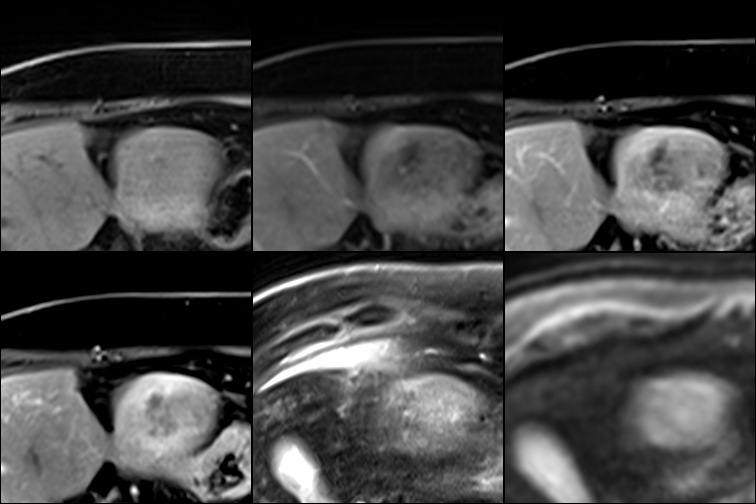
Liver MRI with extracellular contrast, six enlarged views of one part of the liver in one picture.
Top row, left to right: pre-contrast T1; arterial phase; portal venous phase. Bottom row: delayed phase; fat-suppressed T2; high-b DWI.
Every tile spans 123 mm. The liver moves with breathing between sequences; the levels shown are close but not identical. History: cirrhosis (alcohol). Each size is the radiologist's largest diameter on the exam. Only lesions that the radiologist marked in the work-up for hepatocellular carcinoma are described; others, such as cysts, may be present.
FINDINGS: This image shows a 6.2 cm mass in segments 2 and 3. It is darker than the liver on pre-contrast T1. It is darker than the liver in the arterial phase. It is darker than the liver in the portal venous phase (washout). It is about isointense to the liver in the delayed phase and is bordered by an enhancing capsule. It has high signal on T2. It is markedly hyperintense on high b-value diffusion. Arterial phase hyperenhancement was recorded for this lesion but is not obvious on these views.
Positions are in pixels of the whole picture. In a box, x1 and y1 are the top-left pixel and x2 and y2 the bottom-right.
On the arterial phase tile, the mass lies within x1=377 y1=132 x2=468 y2=198. On the pre-contrast T1 tile, the mass lies within x1=123 y1=133 x2=234 y2=200.
Summary: 6.2 cm mass in segments 2 and 3. Major LI-RADS features recorded: arterial phase hyperenhancement, washout and an enhancing capsule. Also recorded: mosaic architecture and necrosis. LR-5 (definitely HCC). HCC by imaging criteria.